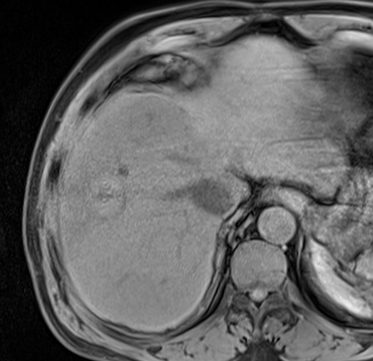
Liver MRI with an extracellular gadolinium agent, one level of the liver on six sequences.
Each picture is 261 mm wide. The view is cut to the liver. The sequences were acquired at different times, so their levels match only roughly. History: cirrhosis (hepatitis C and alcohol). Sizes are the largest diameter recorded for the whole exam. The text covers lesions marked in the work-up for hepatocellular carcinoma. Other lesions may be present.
Image 1 of 6: Fat-suppressed T1 before contrast. A 37 mm lesion in segment VIII is about isointense to the liver on pre-contrast T1.
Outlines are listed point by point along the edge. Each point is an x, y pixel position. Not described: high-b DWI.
Outline of the 37 mm lesion in segment VIII: 105,174 116,177 121,185 121,204 119,211 113,213 107,218 104,218 98,213 96,204 91,198 92,182 96,178.
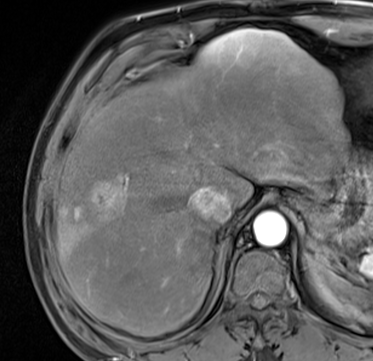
Image 2 of 6: T1 fat-sat after contrast, arterial phase. The 37 mm lesion in segment VIII enhances more than the liver in the arterial phase. The outline of the 37 mm lesion in segment VIII runs through 99,181 106,181 121,190 124,206 119,215 115,218 107,218 101,214 96,209 93,202 95,198 93,196 87,196 93,185.
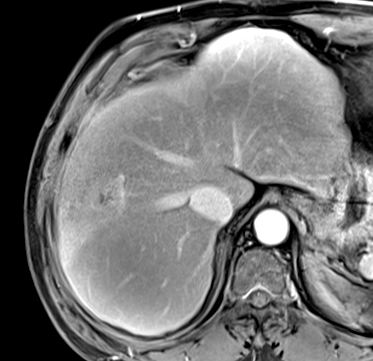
Image 3 of 6: Portal venous phase T1 with fat suppression. The 37 mm lesion in segment VIII is about isointense to the liver in the portal venous phase. The outline of the 37 mm lesion in segment VIII runs through 104,176 111,176 123,185 123,214 113,225 107,224 96,215 92,214 87,205 86,195 88,191.
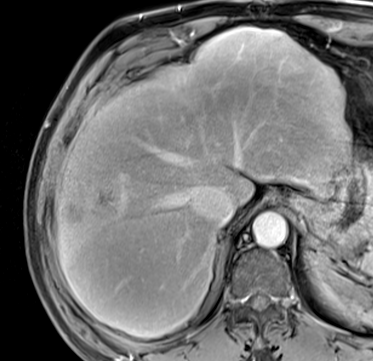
Image 4 of 6: Delayed phase T1 with fat suppression. The 37 mm lesion in segment VIII is partly darker than the liver in the delayed phase (subtle washout) and has an enhancing capsule. The outline of the 37 mm lesion in segment VIII runs through 111,179 119,182 123,188 123,207 116,221 105,221 95,216 92,211 91,203 96,188.
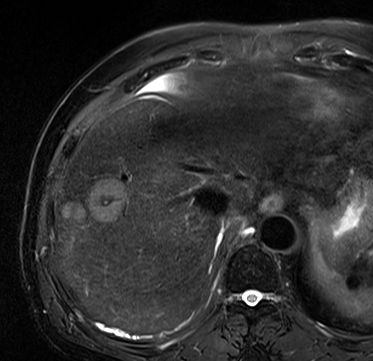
Image 5 of 6: T2 with fat suppression. The 37 mm lesion in segment VIII is brighter than the liver on T2. Outline of the 37 mm lesion in segment VIII: 108,178 121,182 125,187 125,202 113,218 110,220 101,220 89,209 88,195 99,183.
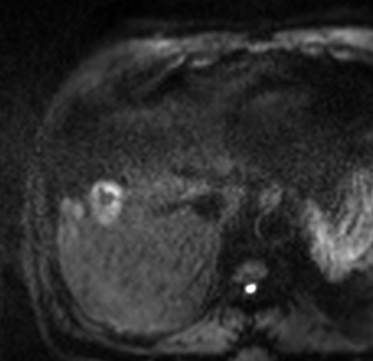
Image 6 of 6: DWI at high b-value (b = 600).
Summary: Lesion of 37 mm in segment VIII. LI-RADS LR-5. Biopsy: moderately differentiated hepatocellular carcinoma. A further 21 mm lesion in segment VIII is also in view (LR-5, HCC by imaging).